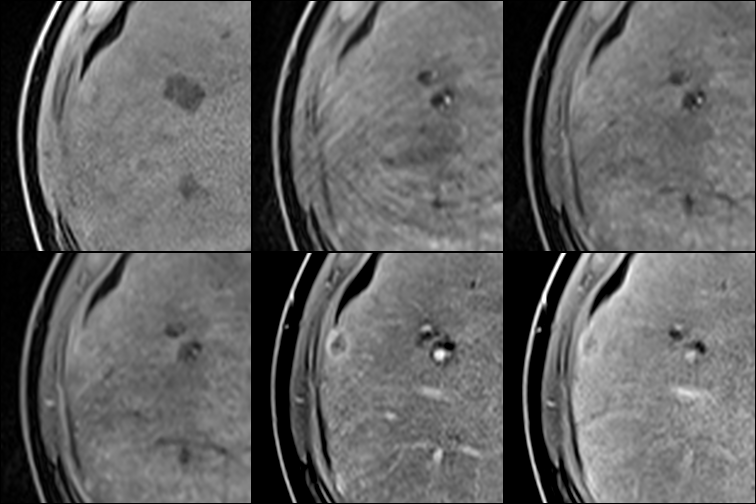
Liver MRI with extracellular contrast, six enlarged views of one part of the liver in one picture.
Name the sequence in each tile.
Tiles from left to right. Upper row: pre-contrast T1; arterial phase, first of three in one breath-hold; second of three arterial acquisitions. Lower row: arterial phase, third of three in one breath-hold; portal venous phase; delayed phase.
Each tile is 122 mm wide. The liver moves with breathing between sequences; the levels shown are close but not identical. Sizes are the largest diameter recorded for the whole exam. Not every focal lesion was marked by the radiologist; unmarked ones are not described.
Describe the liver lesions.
There is a nodule of 15 mm in segment 8. It is mildly hyperintense on pre-contrast T1. It has nearly the same signal as the liver in the arterial phase. It is darker than the liver in the portal venous phase (washout) and is bordered by an enhancing capsule. It shows subtle washout in the delayed phase. The radiologist also recorded arterial phase hyperenhancement, which is hard to see on these views.
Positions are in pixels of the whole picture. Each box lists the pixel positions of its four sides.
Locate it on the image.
Position of the nodule on the pre-contrast T1 tile: left=81, top=84, right=94, bottom=103.
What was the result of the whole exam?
15 mm segment 8 nodule. Major features: arterial phase hyperenhancement, washout and an enhancing capsule. Further features on the exam: fat in the lesion. LI-RADS LR-5. HCC by imaging criteria.